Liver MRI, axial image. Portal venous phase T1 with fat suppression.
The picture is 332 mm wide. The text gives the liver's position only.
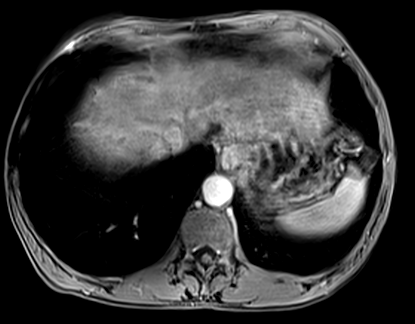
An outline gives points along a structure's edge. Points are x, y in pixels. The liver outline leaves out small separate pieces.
The liver's border passes through (210, 68) (230, 68) (237, 69) (239, 71) (260, 72) (262, 74) (280, 75) (282, 77) (288, 77) (298, 81) (301, 84) (308, 86) (321, 98) (322, 105) (324, 107) (324, 121) (312, 134) (304, 135) (295, 129) (291, 129) (273, 137) (265, 137) (261, 135) (231, 132) (223, 123) (211, 122) (208, 120) (196, 135) (184, 139) (181, 134) (181, 128) (176, 123) (172, 123) (164, 128) (160, 134) (161, 138) (168, 144) (168, 148) (165, 153) (156, 157) (130, 157) (123, 154) (111, 153) (90, 140) (86, 129) (87, 111) (92, 103) (109, 86) (125, 78) (152, 75) (163, 71).